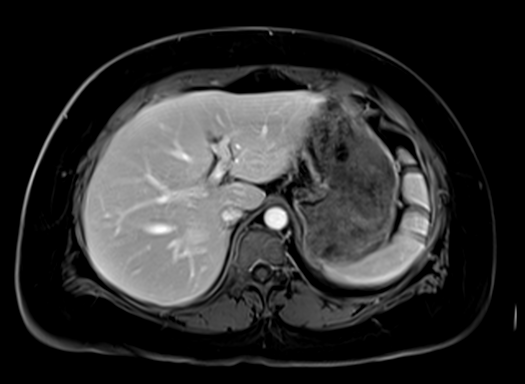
MRI of the liver, axial slice.
T1 fat-sat after contrast, portal venous phase.
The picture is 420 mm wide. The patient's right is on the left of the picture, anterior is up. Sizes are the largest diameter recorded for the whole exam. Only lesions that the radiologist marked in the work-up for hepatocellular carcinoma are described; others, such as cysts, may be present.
Observation of 21 mm in segment VII. It is brighter than the liver in the portal venous phase and has no enhancing capsule. The radiologist also recorded washout in the portal venous phase, which is hard to see on this image.
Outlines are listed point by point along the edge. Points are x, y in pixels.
Outline of the observation: (194, 228) (207, 231) (207, 239) (204, 242) (190, 243) (185, 238) (187, 232). On the whole exam it was read as LI-RADS LR-5. Biopsy showed well differentiated hepatocellular carcinoma.